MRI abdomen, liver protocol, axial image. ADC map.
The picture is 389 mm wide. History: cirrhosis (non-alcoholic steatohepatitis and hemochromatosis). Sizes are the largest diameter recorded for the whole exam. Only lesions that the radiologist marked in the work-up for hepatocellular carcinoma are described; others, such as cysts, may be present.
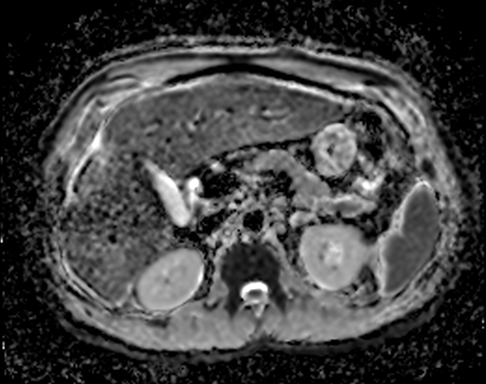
Impression: No HCC was found on this exam.